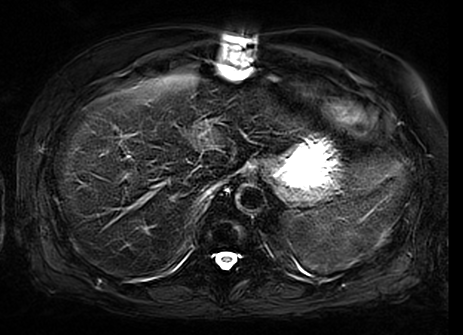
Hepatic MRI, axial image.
T2 with fat suppression.
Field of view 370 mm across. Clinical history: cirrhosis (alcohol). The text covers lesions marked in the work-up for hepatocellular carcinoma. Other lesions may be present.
Findings: A lesion in segments 2 and 4 is seen. It is slightly brighter than the liver on T2. It is cut away from its widest part here.
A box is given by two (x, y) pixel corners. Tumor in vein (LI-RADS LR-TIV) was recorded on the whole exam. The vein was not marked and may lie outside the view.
Bounding box of the lesion: (189, 124)-(225, 150).